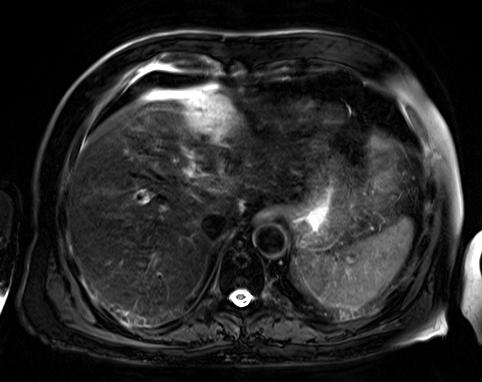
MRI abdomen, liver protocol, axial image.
T2 fat-sat.
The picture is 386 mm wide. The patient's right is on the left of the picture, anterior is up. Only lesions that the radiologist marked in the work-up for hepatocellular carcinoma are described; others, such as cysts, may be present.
Reading: There is a lesion of 62 mm in segments 2 and 3. It is brighter than the liver on T2. This slice passes off its center.
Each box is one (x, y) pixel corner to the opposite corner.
Bounding box of the lesion: (186, 95) to (235, 132).